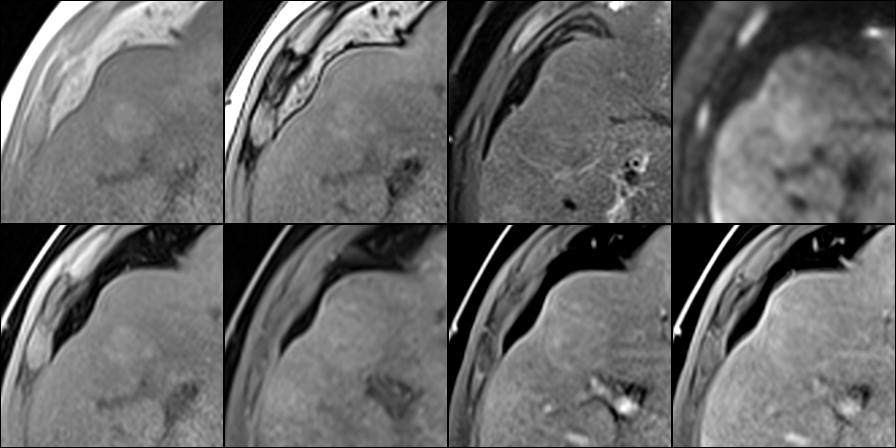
Hepatic MRI with an extracellular gadolinium agent, a panel of eight enlarged axial views of the same region.
Top row, left to right: in-phase T1; opposed-phase T1; fat-suppressed T2; high-b DWI. Bottom row: pre-contrast T1; arterial phase; portal venous phase; delayed phase.
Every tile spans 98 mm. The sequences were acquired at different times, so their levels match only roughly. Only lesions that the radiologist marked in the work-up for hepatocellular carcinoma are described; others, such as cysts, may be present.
There is a 28 mm nodule in segment 8. It has nearly the same signal as the liver on T2. It is hyperintense on high b-value diffusion. It is slightly brighter than the liver on pre-contrast T1. It is hyperintense in the arterial phase. It shows no washout in the portal venous phase and is bordered by an enhancing capsule. It does not wash out in the delayed phase.
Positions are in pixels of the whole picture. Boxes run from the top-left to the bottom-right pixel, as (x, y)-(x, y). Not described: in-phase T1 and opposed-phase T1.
Position of the 28 mm nodule in segment 8 on the arterial phase tile: (328, 324)-(379, 367). LR-5, definitely HCC. Diagnosed as hepatocellular carcinoma on imaging. A further 15 mm nodule in segment 8 is also in view (LR-5, HCC by imaging).